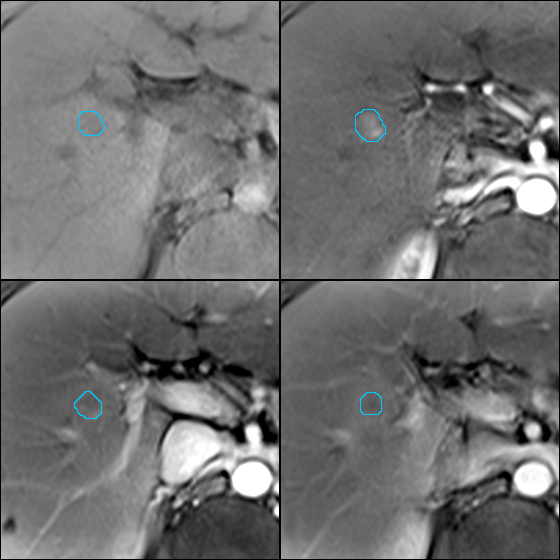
Liver MRI with gadolinium, a panel of four enlarged axial views of the same region.
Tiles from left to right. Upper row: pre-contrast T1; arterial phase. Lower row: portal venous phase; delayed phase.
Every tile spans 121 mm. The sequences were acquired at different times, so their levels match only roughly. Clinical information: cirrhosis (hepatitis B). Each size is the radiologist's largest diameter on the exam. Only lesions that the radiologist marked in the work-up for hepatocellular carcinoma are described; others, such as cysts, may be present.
Description: An observation of 1.4 cm in segment 5 is seen. It is about isointense to the liver on pre-contrast T1. It is hyperenhancing in the arterial phase. It shows subtle washout in the portal venous phase and has no enhancing capsule. It washes out in the delayed phase. It is cut away from its widest part on these views.
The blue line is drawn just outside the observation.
Impression: Observation of 1.4 cm in segment 5. LI-RADS LR-5. HCC by imaging criteria.